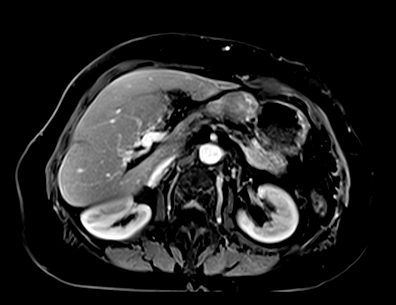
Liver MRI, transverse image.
T1 fat-sat after contrast, portal venous phase.
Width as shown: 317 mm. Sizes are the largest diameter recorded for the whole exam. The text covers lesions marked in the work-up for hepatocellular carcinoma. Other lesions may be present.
Reading: A 3.2 cm observation in the liver is seen. It is visible in the portal venous phase.
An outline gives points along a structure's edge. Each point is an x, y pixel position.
Outline of the observation: (236, 92) (251, 93) (256, 103) (251, 116) (239, 122) (235, 122) (225, 117) (220, 109) (221, 99) (230, 93).
Summary: Reading of the full exam: LR-5 (definitely HCC). Biopsy: moderately differentiated hepatocellular carcinoma.